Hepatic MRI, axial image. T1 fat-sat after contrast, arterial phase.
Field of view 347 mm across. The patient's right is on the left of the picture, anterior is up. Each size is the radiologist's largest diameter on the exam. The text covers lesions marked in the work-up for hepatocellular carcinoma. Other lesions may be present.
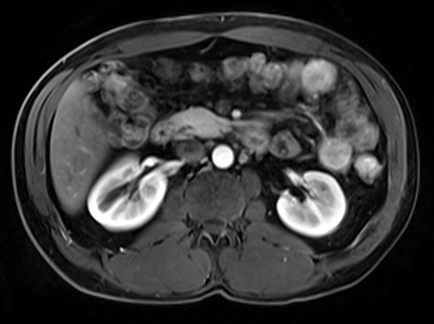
Impression: This patient had no HCC. Chronic liver disease without cirrhosis.
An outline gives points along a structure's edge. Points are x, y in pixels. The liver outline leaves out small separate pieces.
Liver outline: (77, 79) (80, 79) (83, 90) (95, 106) (95, 112) (90, 116) (90, 118) (95, 124) (101, 127) (107, 151) (106, 157) (95, 172) (83, 200) (75, 211) (68, 211) (63, 204) (54, 176) (53, 165) (51, 162) (51, 151) (53, 148) (54, 125) (58, 111) (65, 96).